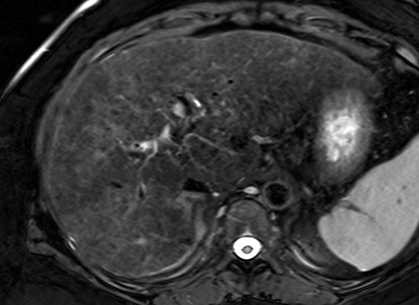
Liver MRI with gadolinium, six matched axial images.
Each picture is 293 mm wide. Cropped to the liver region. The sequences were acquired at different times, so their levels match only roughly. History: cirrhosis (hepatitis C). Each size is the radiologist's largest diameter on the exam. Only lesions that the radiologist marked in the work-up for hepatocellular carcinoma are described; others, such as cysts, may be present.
1. T2 with fat suppression.
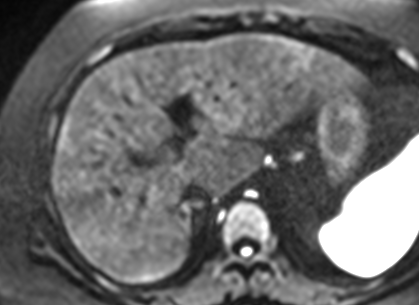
2. Diffusion-weighted, high b-value (b = 800 s/mm²).
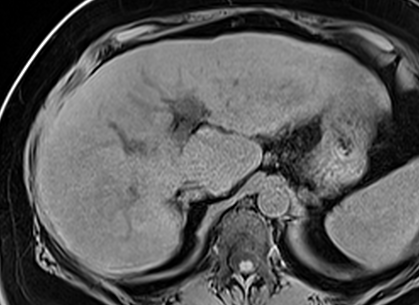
3. Fat-suppressed T1 before contrast.
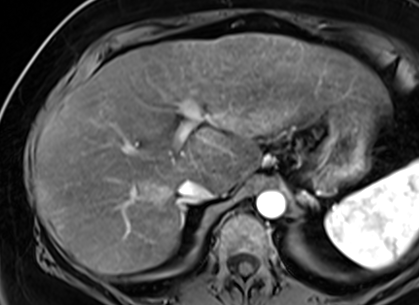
4. Fat-suppressed T1, arterial phase.
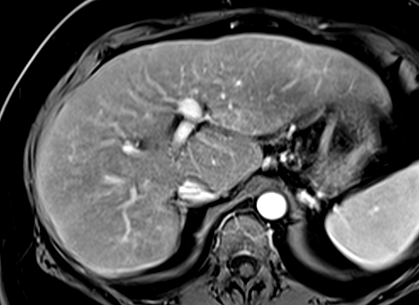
5. Fat-suppressed T1, portal venous phase.
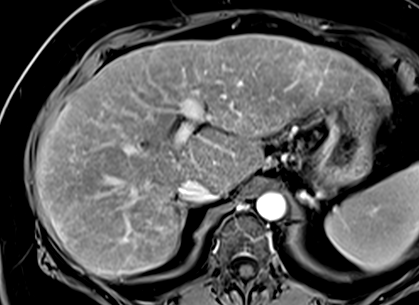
6. Fat-suppressed T1, delayed phase.
This patient had no HCC.